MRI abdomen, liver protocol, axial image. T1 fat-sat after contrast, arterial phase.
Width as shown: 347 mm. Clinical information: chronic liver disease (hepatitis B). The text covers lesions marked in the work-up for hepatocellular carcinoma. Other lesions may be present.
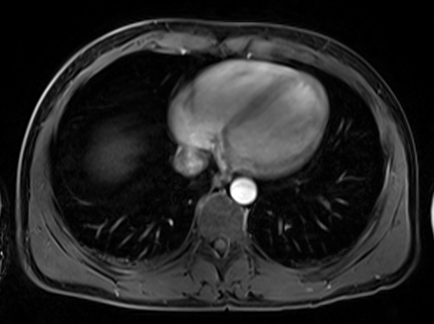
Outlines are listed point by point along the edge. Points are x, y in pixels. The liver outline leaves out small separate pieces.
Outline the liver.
Liver outline: 112,124 134,126 142,130 145,136 145,147 137,167 129,176 115,183 103,182 96,176 91,168 91,151 93,142 101,130.